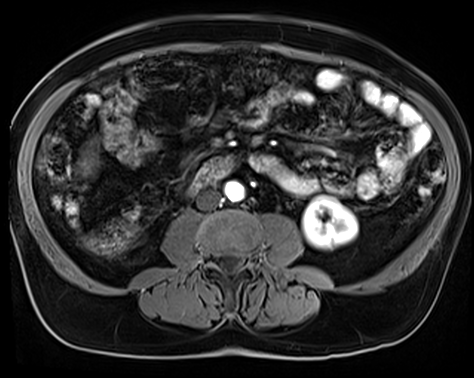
MRI of the liver, axial slice.
T1 fat-sat after contrast, arterial phase.
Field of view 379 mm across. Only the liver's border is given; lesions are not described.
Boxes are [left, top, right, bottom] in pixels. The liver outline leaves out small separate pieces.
Bounding box of the liver: [83, 147, 95, 174].